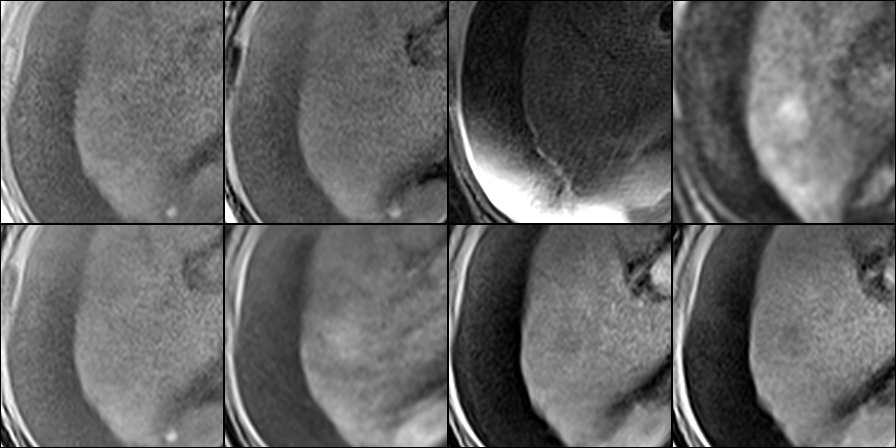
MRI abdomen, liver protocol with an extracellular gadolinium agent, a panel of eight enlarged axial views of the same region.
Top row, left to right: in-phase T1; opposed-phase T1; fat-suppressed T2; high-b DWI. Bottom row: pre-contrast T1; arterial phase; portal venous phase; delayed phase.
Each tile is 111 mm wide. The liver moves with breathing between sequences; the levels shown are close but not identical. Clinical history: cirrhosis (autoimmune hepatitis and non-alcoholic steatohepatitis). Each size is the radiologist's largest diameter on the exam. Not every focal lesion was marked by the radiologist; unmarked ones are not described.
There is a 15 mm nodule in segment 6. It has high signal on high b-value diffusion. It is hyperenhancing in the arterial phase. It washes out in the portal venous phase and shows no capsule. It washes out in the delayed phase. It has no correlate on T2 or on pre-contrast T1.
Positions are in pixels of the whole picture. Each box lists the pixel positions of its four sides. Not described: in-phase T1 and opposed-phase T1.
On the portal venous phase tile, the nodule lies within left=557, top=331, right=582, bottom=352. LI-RADS category LR-5 (definitely HCC). Diagnosed as hepatocellular carcinoma on imaging.